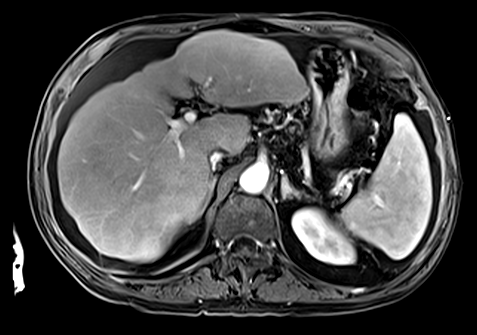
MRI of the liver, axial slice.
T1 fat-sat after contrast, portal venous phase.
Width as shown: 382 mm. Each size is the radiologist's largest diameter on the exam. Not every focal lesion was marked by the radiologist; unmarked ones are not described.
- Impression: No hepatocellular carcinoma was diagnosed in this patient. Background: cirrhosis.